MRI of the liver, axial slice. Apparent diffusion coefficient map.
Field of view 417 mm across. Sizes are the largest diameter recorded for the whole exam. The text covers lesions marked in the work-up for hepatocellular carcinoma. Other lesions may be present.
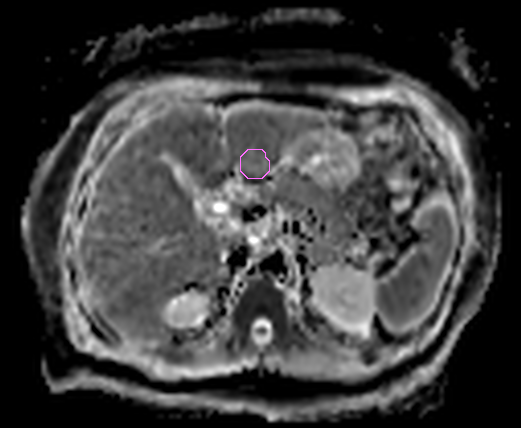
Description: 25 mm segment 3 observation. It is bright on the ADC map.
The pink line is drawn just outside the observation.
IMPRESSION: Reading of the full exam: LI-RADS LR-5. Diagnosed as hepatocellular carcinoma on imaging.